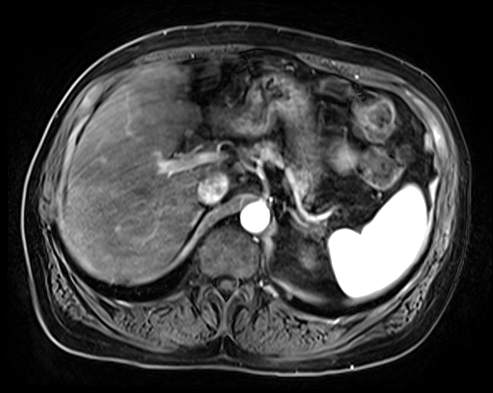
Liver MRI, axial slice.
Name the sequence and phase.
T1 fat-sat after contrast, arterial phase.
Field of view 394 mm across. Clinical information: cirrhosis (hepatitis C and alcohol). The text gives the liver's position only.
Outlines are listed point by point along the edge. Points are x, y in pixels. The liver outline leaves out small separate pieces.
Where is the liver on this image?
The liver's border passes through 173,69 180,72 191,86 190,90 197,106 198,116 196,124 180,134 170,153 165,154 159,151 156,153 152,170 164,181 169,177 175,177 203,169 203,173 192,186 193,198 201,207 201,210 193,224 183,236 175,251 166,261 141,274 115,274 98,267 81,250 74,235 70,221 70,190 72,187 75,166 81,146 93,121 102,107 114,95 148,74.